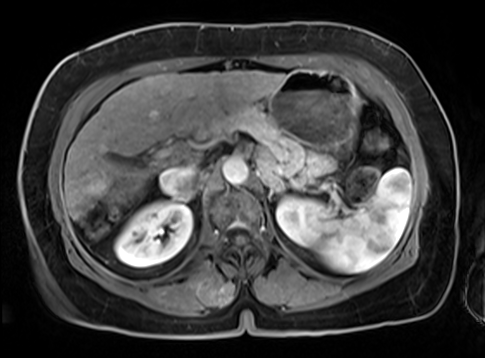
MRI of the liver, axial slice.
Arterial phase T1 with fat suppression.
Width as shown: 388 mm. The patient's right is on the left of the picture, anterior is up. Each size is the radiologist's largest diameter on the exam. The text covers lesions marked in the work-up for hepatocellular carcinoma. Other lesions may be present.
30 mm mass in segment V. It is hyperenhancing in the arterial phase. It is cut away from its widest part here.
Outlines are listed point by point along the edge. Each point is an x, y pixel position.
The outline of the mass runs through 95,179 101,179 107,184 105,194 100,198 95,198 89,192 89,187 92,181. Reading of the full exam: LI-RADS category LR-5 (definitely HCC). Biopsy showed well differentiated hepatocellular carcinoma.